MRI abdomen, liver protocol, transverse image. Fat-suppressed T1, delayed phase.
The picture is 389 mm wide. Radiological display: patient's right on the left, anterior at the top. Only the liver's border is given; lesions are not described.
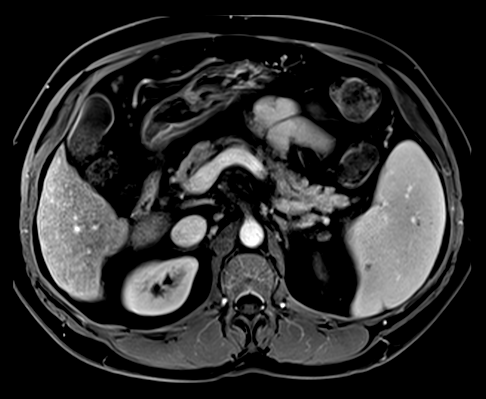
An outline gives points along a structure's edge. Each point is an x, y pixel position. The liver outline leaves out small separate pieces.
Liver outline: 61,141 71,165 86,186 103,200 114,205 125,217 126,232 122,236 122,245 117,250 107,255 107,261 105,264 105,291 102,303 99,305 88,305 71,299 54,280 47,264 40,256 37,248 38,189 43,179 44,169 53,155 55,148. Another part of it: 160,211 165,217 165,231 162,237 154,244 148,245 143,250 136,248 130,240 132,221.